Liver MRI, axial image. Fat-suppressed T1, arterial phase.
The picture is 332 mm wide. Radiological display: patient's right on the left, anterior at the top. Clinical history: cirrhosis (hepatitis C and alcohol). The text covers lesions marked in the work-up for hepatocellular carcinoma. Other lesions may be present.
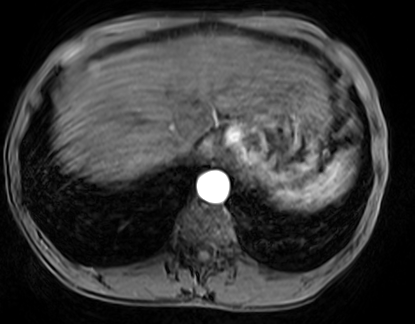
Findings: This image shows a 17 mm segment 8 nodule. It is hyperenhancing in the arterial phase.
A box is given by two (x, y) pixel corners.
The nodule lies within (89, 62)-(100, 78).
IMPRESSION: On the whole exam it was read as LR-5 (definitely HCC). Diagnosed as hepatocellular carcinoma on imaging.